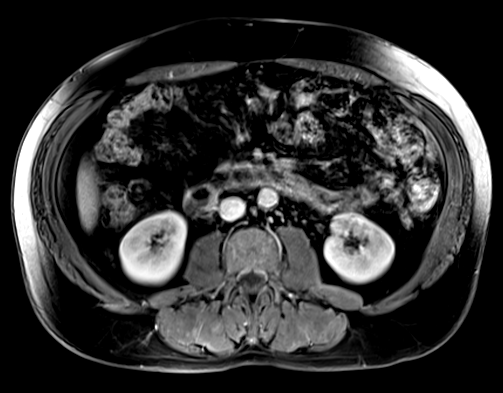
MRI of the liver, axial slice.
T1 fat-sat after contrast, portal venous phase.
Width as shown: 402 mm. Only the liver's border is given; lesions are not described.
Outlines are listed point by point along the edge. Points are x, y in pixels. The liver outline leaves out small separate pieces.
Liver outline: (83, 173) (88, 177) (93, 193) (93, 223) (91, 227) (86, 226) (80, 210) (79, 178).